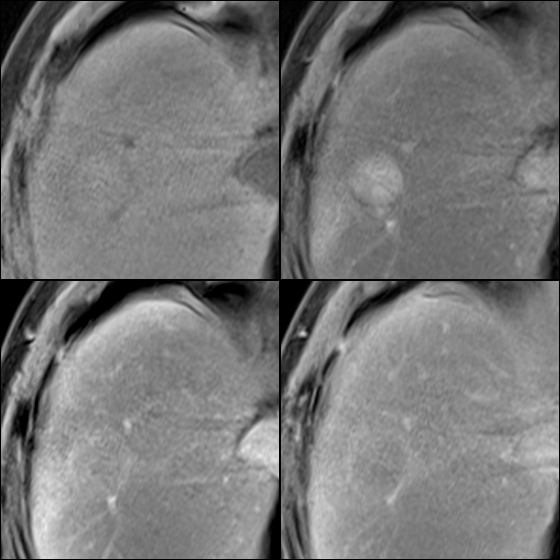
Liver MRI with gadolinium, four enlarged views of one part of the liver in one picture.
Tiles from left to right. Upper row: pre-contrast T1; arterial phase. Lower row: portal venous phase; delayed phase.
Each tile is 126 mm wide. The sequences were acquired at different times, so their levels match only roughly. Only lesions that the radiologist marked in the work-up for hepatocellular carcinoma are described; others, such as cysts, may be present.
FINDINGS: A 37 mm lesion in segment VIII is seen. It is about isointense to the liver on pre-contrast T1. It shows arterial phase hyperenhancement. It is about isointense to the liver in the portal venous phase. It is partly darker than the liver in the delayed phase (subtle washout) and has an enhancing capsule.
IMPRESSION: 37 mm segment VIII lesion. LR-5 (definitely HCC). Biopsy showed moderately differentiated hepatocellular carcinoma.